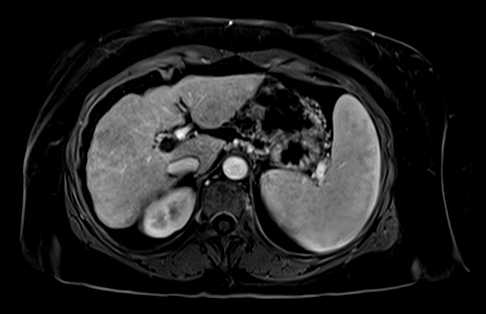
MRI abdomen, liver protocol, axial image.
Portal venous phase T1 with fat suppression.
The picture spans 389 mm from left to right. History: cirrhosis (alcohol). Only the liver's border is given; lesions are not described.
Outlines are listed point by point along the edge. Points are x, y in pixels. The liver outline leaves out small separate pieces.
Liver outline: 260,76 263,77 254,87 252,95 248,95 224,120 209,128 199,125 194,120 190,106 178,94 174,98 174,104 177,111 183,116 183,120 164,131 155,131 153,133 153,147 161,153 166,153 183,147 200,136 210,136 223,143 214,159 200,172 197,172 198,158 196,156 188,156 184,159 169,162 165,167 165,174 174,178 174,181 165,190 150,199 137,213 131,224 125,227 112,227 101,220 93,199 89,175 89,158 98,124 119,102 129,93 142,98 151,90 159,87 172,87 191,77 241,78.